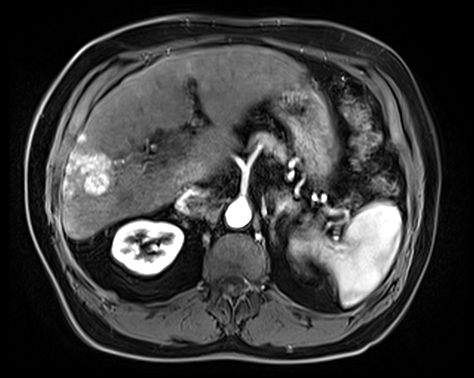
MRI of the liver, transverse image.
T1 fat-sat after contrast, arterial phase.
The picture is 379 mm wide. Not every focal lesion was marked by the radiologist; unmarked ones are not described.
There is a lesion of 6.3 cm in segments 5, 6, 7 and 8. It shows arterial phase hyperenhancement.
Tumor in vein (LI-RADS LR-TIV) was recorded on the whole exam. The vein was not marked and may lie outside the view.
Tissue diagnosis: HCC.